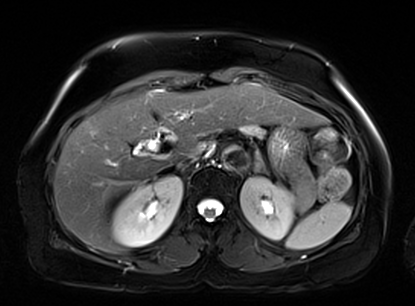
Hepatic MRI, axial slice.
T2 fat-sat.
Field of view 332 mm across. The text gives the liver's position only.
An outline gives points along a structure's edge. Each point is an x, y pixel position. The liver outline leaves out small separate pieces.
The outline of the liver runs through 238,86 271,92 283,100 321,115 329,121 329,125 288,126 262,123 260,125 227,126 202,134 176,160 175,147 179,142 178,132 168,125 158,125 142,143 130,145 128,150 131,156 152,158 167,163 150,174 147,179 123,190 113,200 105,215 108,231 125,248 122,251 111,251 108,248 99,247 86,240 64,221 56,207 53,184 54,170 59,153 71,132 91,115 139,95 156,98 160,95 165,97 186,95 213,89 236,88.